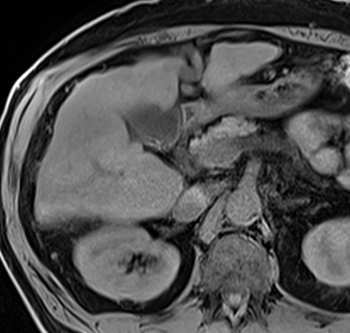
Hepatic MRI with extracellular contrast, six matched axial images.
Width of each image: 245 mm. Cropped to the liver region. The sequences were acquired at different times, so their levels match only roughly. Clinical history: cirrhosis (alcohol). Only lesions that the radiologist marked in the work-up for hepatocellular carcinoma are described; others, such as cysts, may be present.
(1/6) Fat-suppressed T1 before contrast. The 1.0 cm segment VI lesion is not visible on pre-contrast T1.
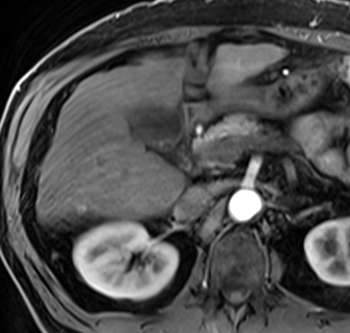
(2/6) First of three arterial acquisitions.
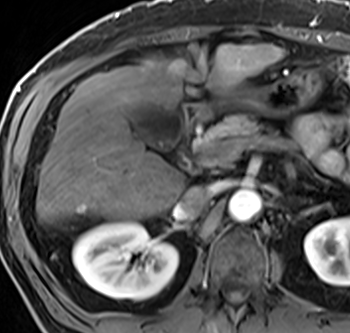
(3/6) Second of three arterial acquisitions.
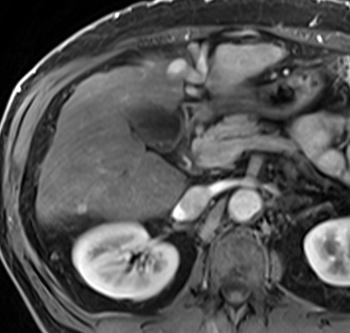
(4/6) Third of three arterial acquisitions. The lesion is brighter than the liver in the arterial phase.
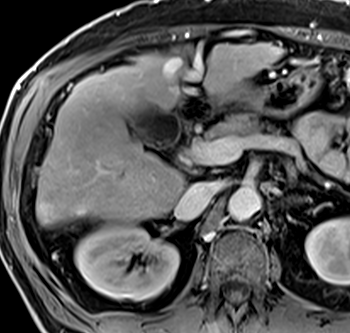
(5/6) Fat-suppressed T1, portal venous phase. The lesion remains hyperintense to the liver in the portal venous phase without washout and shows no capsule.
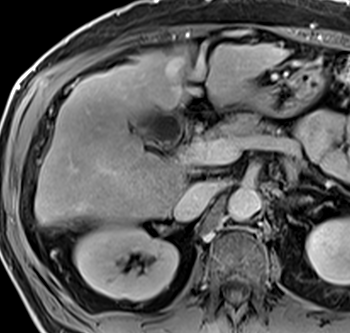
(6/6) Fat-suppressed T1, delayed phase. The lesion stays brighter than the liver in the delayed phase (no washout).
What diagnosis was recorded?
1.0 cm segment VI lesion. LR-2, probably benign. Final label: hemangioma.